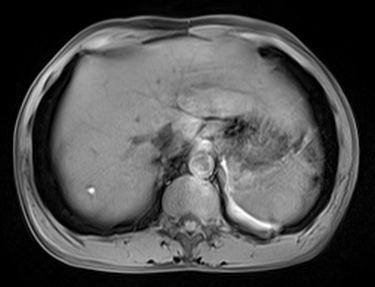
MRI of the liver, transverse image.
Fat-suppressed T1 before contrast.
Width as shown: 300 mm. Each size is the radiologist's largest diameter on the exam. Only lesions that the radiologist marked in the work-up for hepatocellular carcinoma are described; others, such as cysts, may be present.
{"findings": "This image shows a lesion of 10 mm in segment VII. It is brighter than the liver on pre-contrast T1.",
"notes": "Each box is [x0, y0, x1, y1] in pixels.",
"position": "The lesion lies within [86, 185, 95, 194].", "impression": "Reading of the full exam: LR-5, definitely HCC. HCC by imaging criteria."}